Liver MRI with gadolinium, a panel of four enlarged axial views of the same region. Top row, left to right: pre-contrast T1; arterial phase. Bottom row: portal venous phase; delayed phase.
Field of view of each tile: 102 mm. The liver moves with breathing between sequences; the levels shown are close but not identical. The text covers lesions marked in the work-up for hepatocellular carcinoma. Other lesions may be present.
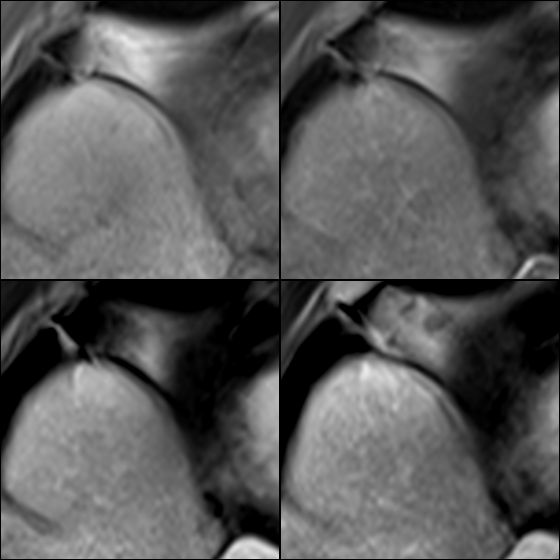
Summary: This patient had no HCC. Known cirrhosis.